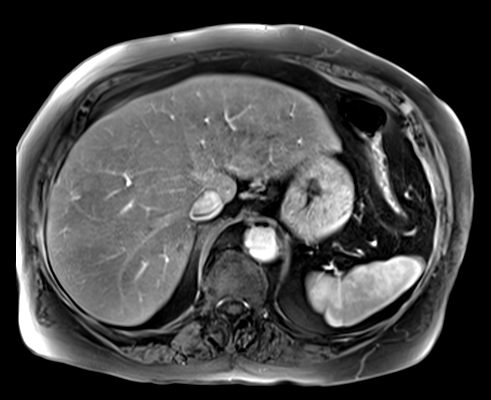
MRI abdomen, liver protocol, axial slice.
T1 fat-sat after contrast, portal venous phase.
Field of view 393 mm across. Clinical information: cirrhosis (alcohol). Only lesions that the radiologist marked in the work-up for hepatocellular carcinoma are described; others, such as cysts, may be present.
Nodule of 12 mm in segment VI. It shows washout in the portal venous phase and has an enhancing capsule. This slice passes off its center. On the whole exam it was read as LI-RADS LR-5. Diagnosed as hepatocellular carcinoma on imaging.